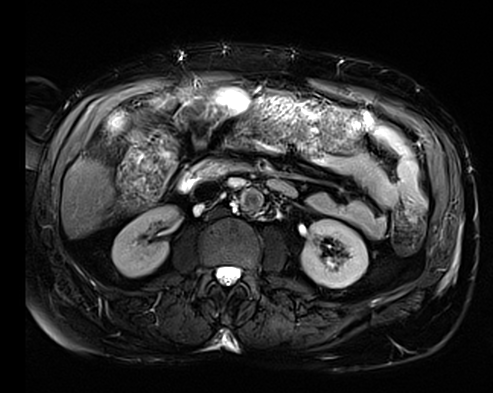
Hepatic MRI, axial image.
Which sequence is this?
T2 fat-sat.
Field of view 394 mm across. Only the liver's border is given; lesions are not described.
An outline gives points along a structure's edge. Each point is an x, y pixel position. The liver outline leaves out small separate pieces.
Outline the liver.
The outline of the liver runs through (80, 158) (93, 161) (105, 172) (110, 180) (111, 188) (113, 190) (113, 200) (110, 205) (101, 211) (96, 225) (90, 231) (76, 236) (70, 232) (65, 222) (65, 179) (71, 167) (75, 165).